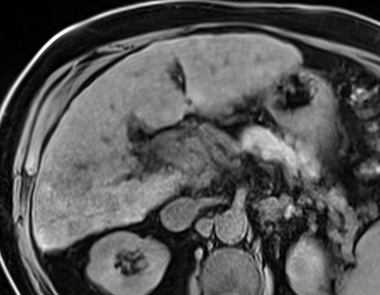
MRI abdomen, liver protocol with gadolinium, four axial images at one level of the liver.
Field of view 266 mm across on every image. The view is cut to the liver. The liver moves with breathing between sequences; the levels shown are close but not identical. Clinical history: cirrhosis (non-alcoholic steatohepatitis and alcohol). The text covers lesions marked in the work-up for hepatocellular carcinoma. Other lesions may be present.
Image 1: Fat-suppressed T1 before contrast. The 6.3 cm lesion in segments 5, 6, 7 and 8 cannot be told from the liver on pre-contrast T1.
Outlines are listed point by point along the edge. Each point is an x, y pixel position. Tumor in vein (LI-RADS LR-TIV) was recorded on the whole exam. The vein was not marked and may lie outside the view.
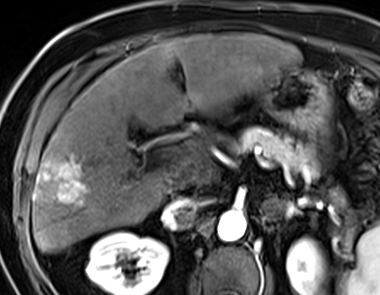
Image 2: Fat-suppressed T1, arterial phase. The lesion enhances more than the liver in the arterial phase. The outline of the lesion runs through 57,135 66,154 72,155 83,166 83,184 88,191 88,200 83,208 74,208 72,203 39,200 33,196 43,157.
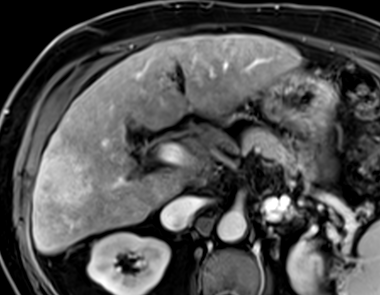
Image 3: T1 fat-sat after contrast, portal venous phase. The lesion remains hyperintense to the liver in the portal venous phase without washout and shows no capsule. The outline of the lesion runs through 59,133 72,150 88,159 90,168 90,196 75,208 60,208 54,202 35,203 36,184 42,171 43,159 50,147 50,142.
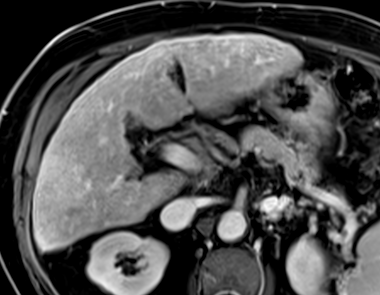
Image 4: Delayed phase T1 with fat suppression. The lesion stays brighter than the liver in the delayed phase (no washout). The outline of the lesion runs through 48,154 62,155 72,162 78,162 85,169 91,186 86,203 81,208 43,208 35,205 42,164.
{"impression": "Lesion of 6.3 cm in segments 5, 6, 7 and 8. Also recorded: mosaic architecture. Tissue diagnosis: HCC."}